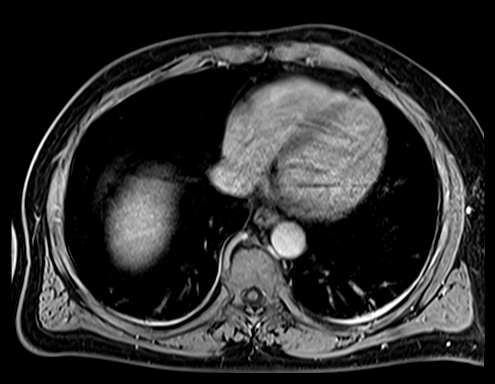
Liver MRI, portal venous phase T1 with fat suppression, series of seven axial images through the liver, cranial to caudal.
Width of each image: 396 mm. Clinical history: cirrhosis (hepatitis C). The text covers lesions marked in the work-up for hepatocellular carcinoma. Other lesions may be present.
Image 1 of 7
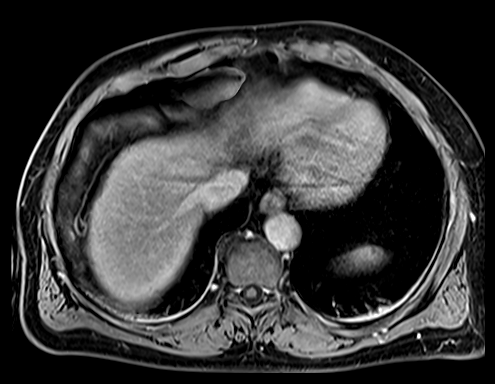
Image 2 of 7
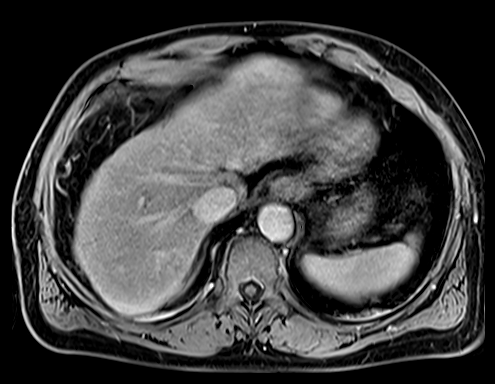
Image 3 of 7
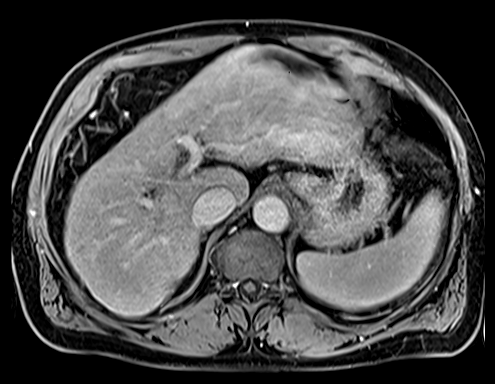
Image 4 of 7: A 21 mm lesion in segment 6 is about isointense to the liver in the portal venous phase.
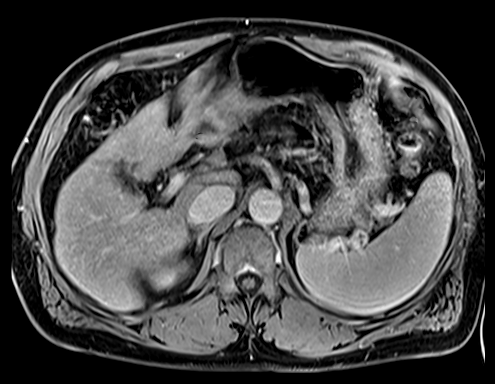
Image 5 of 7
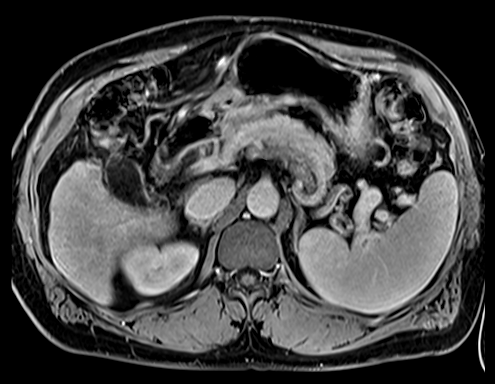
Image 6 of 7
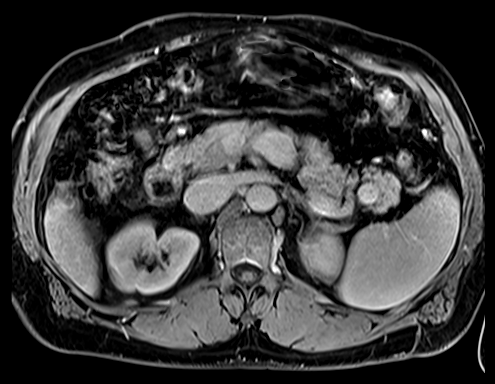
Image 7 of 7
IMPRESSION: Marked on the whole exam (one): 21 mm segment 6 lesion, LR-5, biopsy-proven HCC. Single tumor, early stage by the Barcelona criteria. Background liver as recorded for the exam: moderate cirrhotic distortion and varices as a sign of portal hypertension.